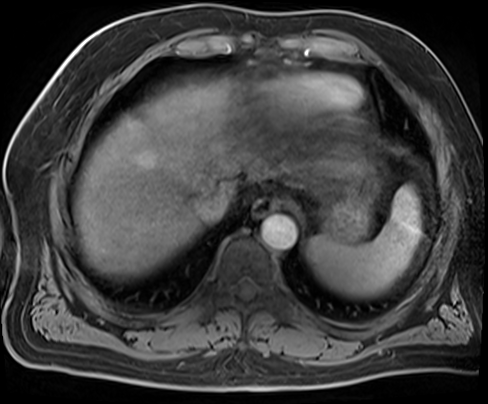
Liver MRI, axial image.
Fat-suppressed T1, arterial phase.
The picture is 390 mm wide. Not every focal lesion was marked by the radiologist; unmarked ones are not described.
This image shows a 1.5 cm observation in segment VIII. It shows arterial phase hyperenhancement.
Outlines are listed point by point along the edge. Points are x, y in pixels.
Outline of the observation: (146, 151) (150, 152) (154, 156) (154, 166) (152, 168) (146, 168) (141, 165) (140, 157) (143, 152). On the whole exam it was read as LR-3 (intermediate probability of malignancy). Recorded as a presumed dysplastic nodule; not diagnosed as HCC.